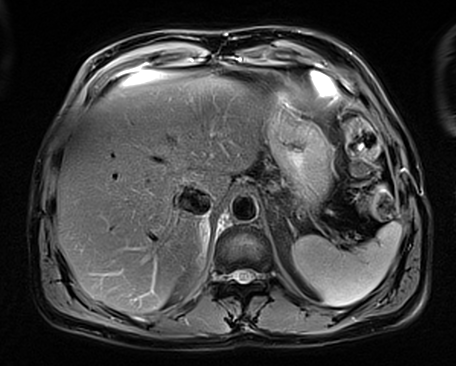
MRI of the liver, transverse image.
T2 fat-sat.
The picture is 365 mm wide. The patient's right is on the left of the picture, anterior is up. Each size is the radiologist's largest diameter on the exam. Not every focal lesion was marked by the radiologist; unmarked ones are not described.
- Impression: No HCC was found on this exam. Chronic liver disease without cirrhosis.
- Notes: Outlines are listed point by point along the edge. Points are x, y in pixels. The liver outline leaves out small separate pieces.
Liver outline: 199,80 236,81 262,90 267,95 273,95 276,98 265,118 264,127 261,133 262,143 259,147 259,152 250,164 241,169 229,170 227,172 227,184 218,202 207,190 198,185 186,184 177,191 177,205 180,211 183,214 197,217 195,222 195,238 197,240 197,246 192,257 182,268 175,285 168,296 161,303 158,303 147,310 135,310 113,306 99,298 96,298 84,289 76,277 68,256 67,248 62,238 62,176 64,174 74,137 87,115 99,103 117,92 126,89 139,89 141,87 185,84.